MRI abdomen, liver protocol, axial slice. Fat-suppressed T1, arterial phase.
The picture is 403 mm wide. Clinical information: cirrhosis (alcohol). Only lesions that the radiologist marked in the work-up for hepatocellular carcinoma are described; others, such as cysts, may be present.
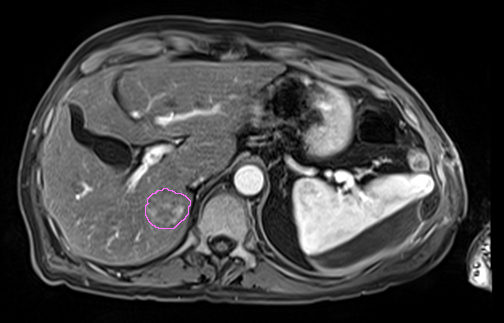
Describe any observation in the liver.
3.5 cm mass in segment VII. It shows arterial phase hyperenhancement.
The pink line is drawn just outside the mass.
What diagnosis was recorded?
With all sequences, the radiologist's category is LR-5 (definitely HCC). Tissue diagnosis: well differentiated HCC.